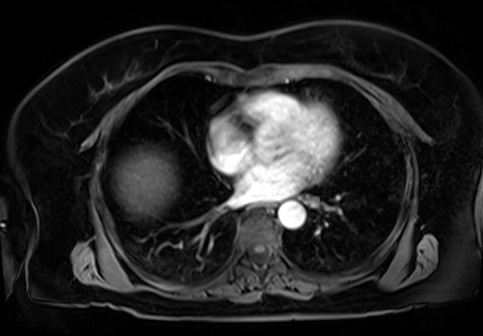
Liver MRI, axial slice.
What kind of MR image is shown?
Arterial phase T1 with fat suppression.
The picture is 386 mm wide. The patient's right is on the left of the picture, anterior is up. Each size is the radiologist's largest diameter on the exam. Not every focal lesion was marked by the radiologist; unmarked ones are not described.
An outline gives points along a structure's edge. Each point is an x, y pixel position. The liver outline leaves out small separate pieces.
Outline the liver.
Liver outline: 141,150 155,150 161,152 168,159 176,175 175,189 169,200 164,205 147,212 134,209 121,196 117,185 120,166 132,152.